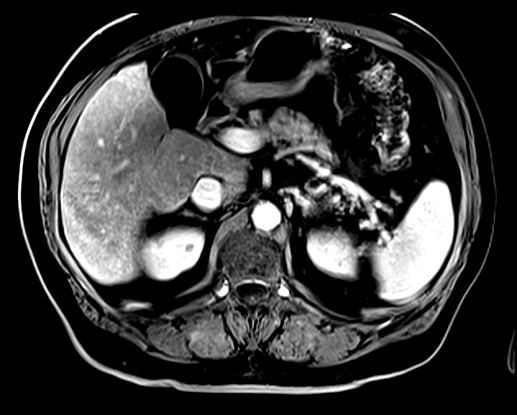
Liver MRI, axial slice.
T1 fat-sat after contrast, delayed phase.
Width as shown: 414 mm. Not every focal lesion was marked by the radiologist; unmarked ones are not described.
Description: This image shows a 1.2 cm segment 6 observation. It is about isointense to the liver in the delayed phase and shows no capsule. It is cut away from its widest part here. The radiologist also recorded washout in the delayed phase, which is at most subtle on this image.